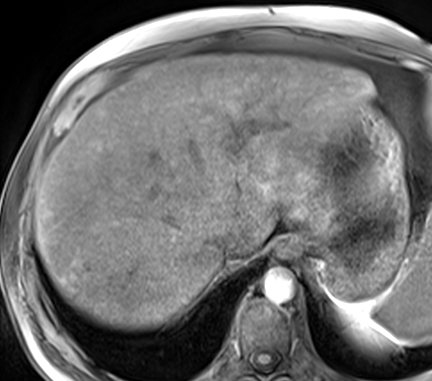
MRI of the liver with extracellular contrast, four matched axial images.
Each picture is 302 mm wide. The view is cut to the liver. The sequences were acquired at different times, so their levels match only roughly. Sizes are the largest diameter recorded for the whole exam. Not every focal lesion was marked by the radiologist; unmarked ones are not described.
1. Fat-suppressed T1 before contrast. A 17 mm nodule in segment VIII is slightly brighter than the liver on pre-contrast T1.
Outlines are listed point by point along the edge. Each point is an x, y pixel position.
The outline of the nodule runs through 116,178 123,178 127,183 126,188 117,189 113,183.
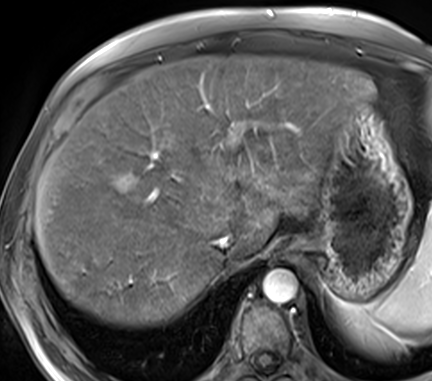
2. T1 fat-sat after contrast, arterial phase. The nodule is hyperenhancing in the arterial phase. The outline of the nodule runs through 126,174 135,176 137,182 126,191 120,191 117,188 117,180.
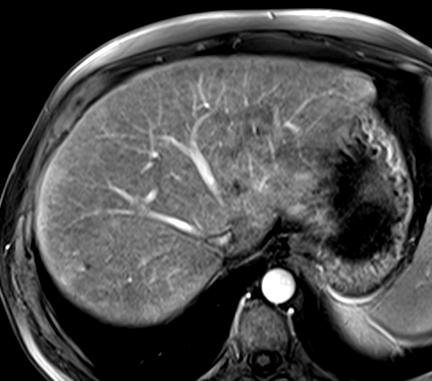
3. Portal venous phase T1 with fat suppression. The nodule is not visible in the portal venous phase.
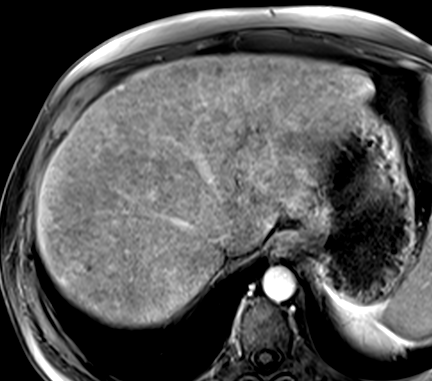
4. T1 fat-sat after contrast, delayed phase. The nodule is not visible in the delayed phase.
Summary: Nodule of 17 mm in segment VIII. Major features: arterial phase hyperenhancement. LI-RADS LR-3. Recorded as a presumed dysplastic nodule; not diagnosed as HCC.